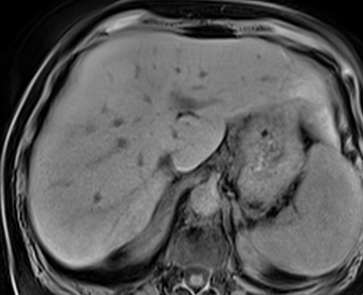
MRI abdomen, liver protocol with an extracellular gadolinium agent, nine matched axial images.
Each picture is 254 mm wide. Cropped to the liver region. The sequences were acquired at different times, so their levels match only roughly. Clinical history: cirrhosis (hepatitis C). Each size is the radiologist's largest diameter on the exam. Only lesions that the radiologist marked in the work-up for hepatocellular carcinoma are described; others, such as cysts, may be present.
Image 1: Unenhanced T1 fat-sat. A 12 mm segment 8 observation has low signal on pre-contrast T1.
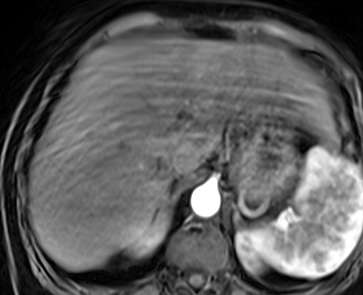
Image 2: First of three arterial acquisitions.
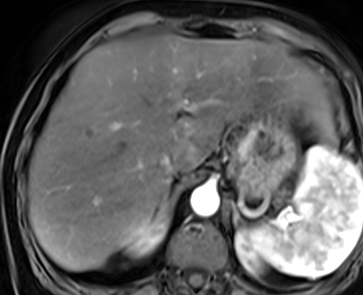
Image 3: Arterial phase, second of three in one breath-hold.
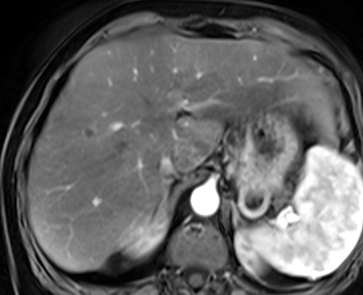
Image 4: Third of three arterial acquisitions. The observation enhances at its periphery in the arterial phase.
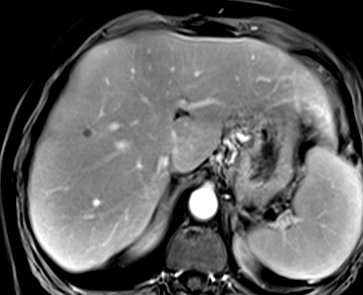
Image 5: T1 fat-sat after contrast, portal venous phase. The observation is darker than the liver in the portal venous phase.
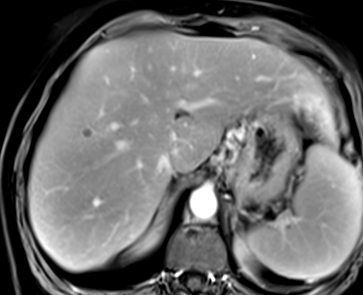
Image 6: Fat-suppressed T1, delayed phase. The observation is darker than the liver in the delayed phase.
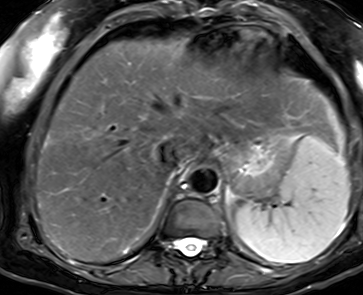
Image 7: T2 with fat suppression. The observation is slightly brighter than the liver on T2.
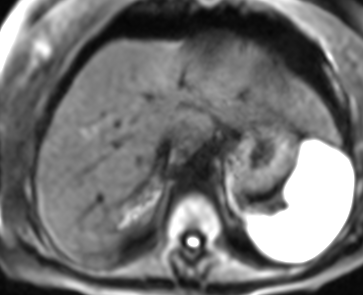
Image 8: DWI at high b-value (b = 800). The observation is mildly hyperintense on high b-value diffusion.
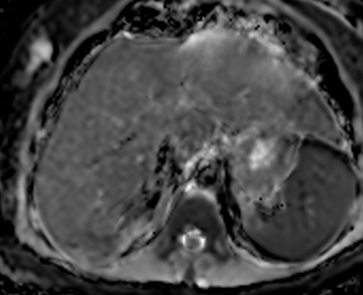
Image 9: ADC map. The observation is visible on the ADC map.
Reading: An enhancing capsule was recorded for this lesion.
Conclusion: 12 mm segment 8 observation. Further features on the exam: fat in the lesion. LI-RADS LR-4. The major features alone give LR-3; ancillary features allow a step up to LR-4. Tissue diagnosis: moderately differentiated HCC.